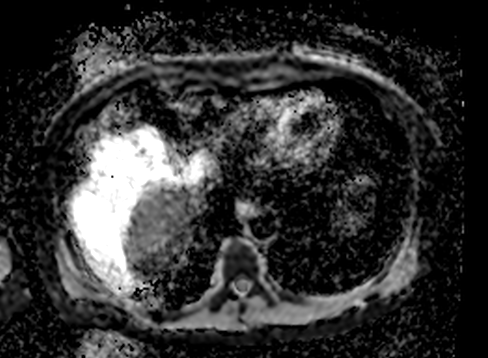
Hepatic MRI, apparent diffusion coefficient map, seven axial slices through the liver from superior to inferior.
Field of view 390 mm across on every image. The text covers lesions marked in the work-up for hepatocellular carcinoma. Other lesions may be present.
(1/7)
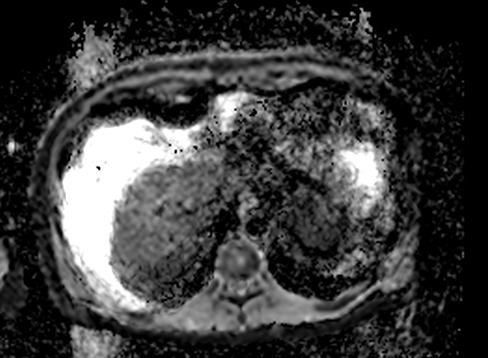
(2/7)
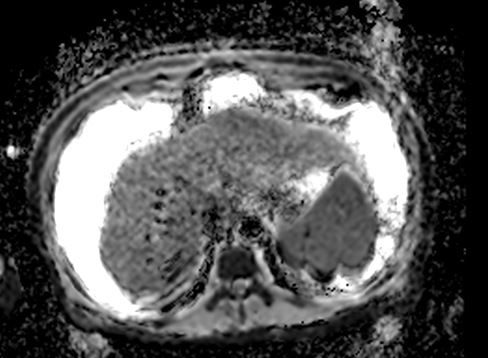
(3/7)
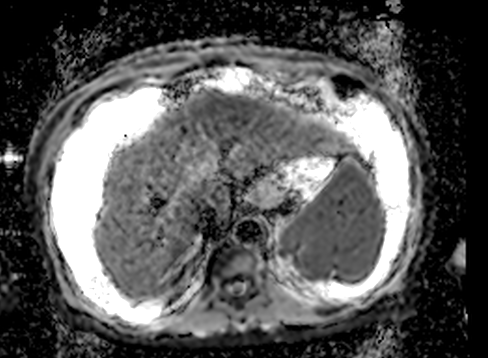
(4/7)
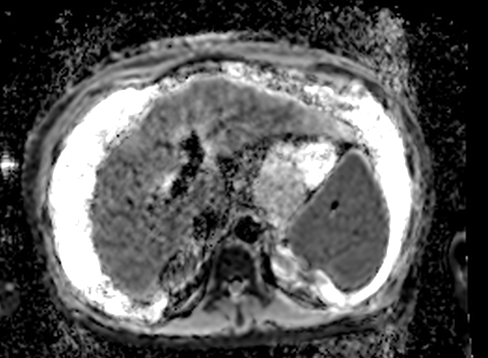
(5/7) A lesion of 15 mm in segment 6 can be seen on the ADC map.
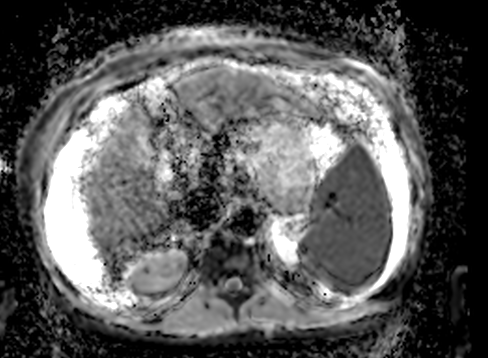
(6/7)
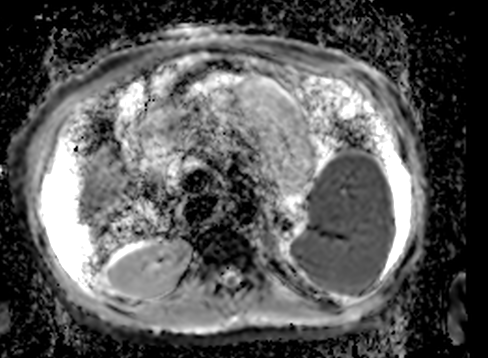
(7/7)
The 18 mm segment 3 lesion has no correlate on the ADC map. Marked on the whole exam (two): 18 mm segment 3 lesion, LR-5, HCC by imaging; 15 mm lesion in segment 6, LR-5, HCC by imaging. Recorded pattern: multiple tumors; Barcelona criteria: early stage. The liver is cirrhotic. Background liver as recorded for the exam: moderate cirrhotic distortion, a nodular contour and varices as a sign of portal hypertension.